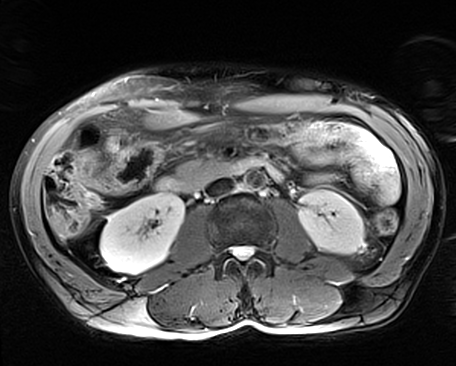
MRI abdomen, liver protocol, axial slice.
Fat-suppressed T2.
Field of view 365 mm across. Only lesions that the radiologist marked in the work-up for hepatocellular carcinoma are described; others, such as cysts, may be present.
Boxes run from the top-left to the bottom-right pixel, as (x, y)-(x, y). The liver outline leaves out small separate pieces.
Bounding box of the liver: (146, 115)-(192, 129). A separate part of the liver in this plane: (50, 217)-(64, 231).